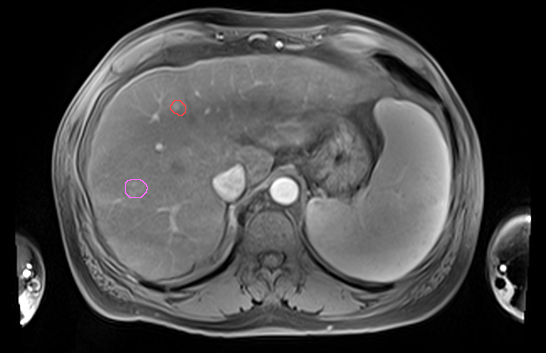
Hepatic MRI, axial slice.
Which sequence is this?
T1 fat-sat after contrast, arterial phase.
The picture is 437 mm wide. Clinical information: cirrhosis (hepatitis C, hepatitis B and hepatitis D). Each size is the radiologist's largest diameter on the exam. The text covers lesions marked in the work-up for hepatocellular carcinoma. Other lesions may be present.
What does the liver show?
There is an 18 mm segment 7 lesion. It is hyperintense in the arterial phase. 12 mm segment 4 lesion. It is hyperenhancing in the arterial phase.
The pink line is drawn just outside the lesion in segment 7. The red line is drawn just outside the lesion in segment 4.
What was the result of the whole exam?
Whole exam. The lesion in segment 7: LR-5, HCC by imaging. The lesion in segment 4: LR-5, HCC by imaging.